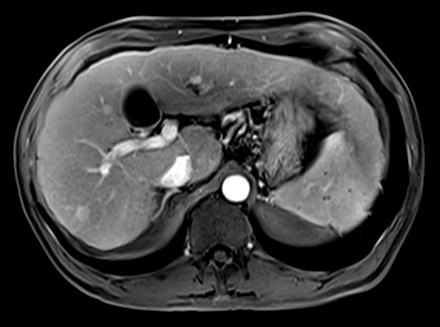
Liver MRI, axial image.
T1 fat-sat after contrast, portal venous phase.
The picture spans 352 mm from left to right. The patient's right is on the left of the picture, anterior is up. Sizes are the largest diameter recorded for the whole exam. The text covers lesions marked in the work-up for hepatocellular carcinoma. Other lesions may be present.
Description: This image shows a 15 mm segment VII lesion. It remains hyperintense to the liver in the portal venous phase without washout.
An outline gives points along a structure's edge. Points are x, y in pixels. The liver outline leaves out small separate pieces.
Outline of the lesion: (80, 206) (84, 206) (88, 210) (88, 217) (86, 219) (81, 220) (77, 217) (77, 210).
The liver's border passes through (159, 48) (263, 48) (286, 55) (296, 62) (314, 65) (330, 74) (338, 75) (346, 82) (350, 82) (362, 94) (367, 104) (368, 114) (380, 151) (380, 172) (375, 175) (368, 173) (363, 162) (354, 151) (348, 133) (337, 115) (319, 101) (277, 100) (274, 103) (233, 110) (222, 115) (198, 115) (184, 126) (200, 127) (212, 139) (216, 147) (216, 169) (200, 180) (190, 180) (168, 189) (165, 192) (164, 202) (152, 228) (143, 239) (122, 246) (91, 246) (83, 239) (56, 224) (42, 205) (37, 187) (37, 149) (39, 147) (40, 126) (47, 102) (50, 100) (50, 96) (72, 74) (93, 60) (111, 53) (123, 53) (131, 50) (157, 50).